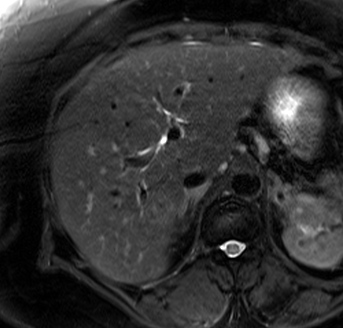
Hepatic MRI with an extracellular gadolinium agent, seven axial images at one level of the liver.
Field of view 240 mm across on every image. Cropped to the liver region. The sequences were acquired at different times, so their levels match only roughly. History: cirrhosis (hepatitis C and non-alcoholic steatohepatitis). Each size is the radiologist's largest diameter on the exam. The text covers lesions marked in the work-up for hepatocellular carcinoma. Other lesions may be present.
Image 1 of 7: T2 fat-sat. A 30 mm segment 7 lesion is slightly brighter than the liver on T2.
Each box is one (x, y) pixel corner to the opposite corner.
The lesion lies within (147, 193) to (172, 222).
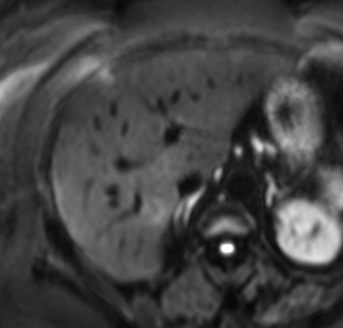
Image 2 of 7: Diffusion-weighted, high b-value (b = 600). The lesion is slightly brighter than the liver on high b-value diffusion. Bounding box of the lesion: (144, 200) to (162, 222).
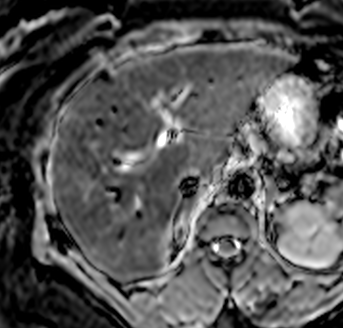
Image 3 of 7: ADC map. The lesion is not visible on the ADC map.
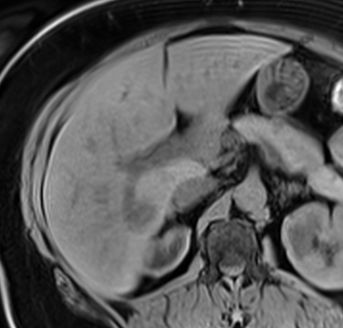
Image 4 of 7: Unenhanced T1 fat-sat. The lesion is hypointense on pre-contrast T1. The lesion lies within (129, 208) to (157, 236).
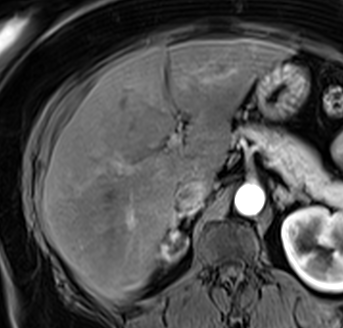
Image 5 of 7: T1 fat-sat after contrast, arterial phase. The lesion shows faint arterial phase hyperenhancement. Bounding box of the lesion: (143, 206) to (169, 238).
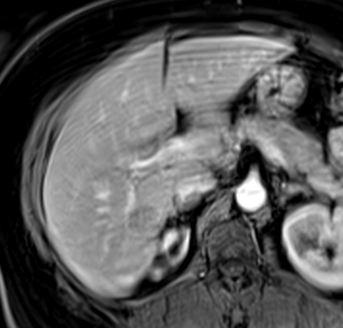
Image 6 of 7: Fat-suppressed T1, portal venous phase. The lesion washes out in the portal venous phase. The lesion lies within (129, 206) to (159, 234).
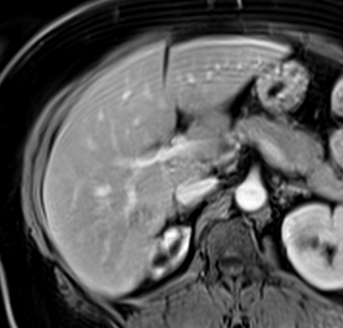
Image 7 of 7: Delayed phase T1 with fat suppression. The lesion shows washout in the delayed phase. Position of the lesion: (129, 206) to (151, 234).
Reading: It is cut away from its widest part on these views.
Conclusion: 30 mm segment 7 lesion. Major features: arterial phase hyperenhancement and washout. Further features on the exam: fat in the lesion. LI-RADS LR-5. Tissue diagnosis: well differentiated HCC.